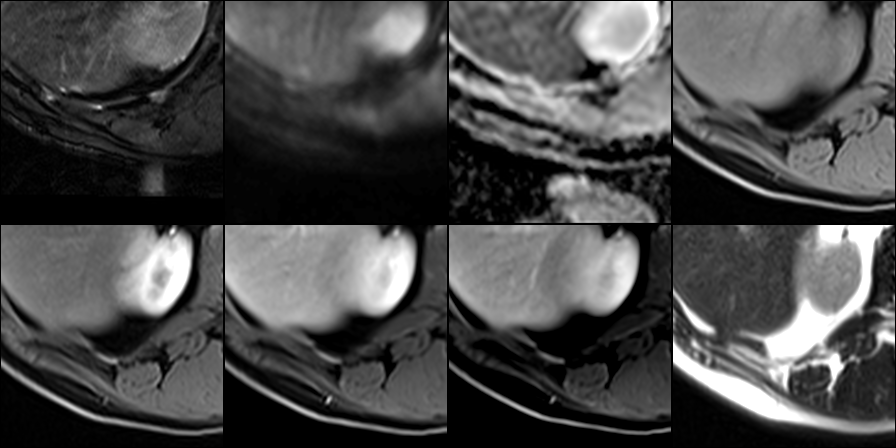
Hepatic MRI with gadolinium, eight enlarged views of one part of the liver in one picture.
Tiles from left to right. Upper row: fat-suppressed T2; high-b DWI; ADC map; pre-contrast T1. Lower row: arterial phase; portal venous phase; delayed phase; T2 HASTE.
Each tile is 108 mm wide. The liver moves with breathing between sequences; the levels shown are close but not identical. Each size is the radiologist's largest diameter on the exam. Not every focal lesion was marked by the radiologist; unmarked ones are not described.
Impression: This patient had no HCC. The liver is cirrhotic.